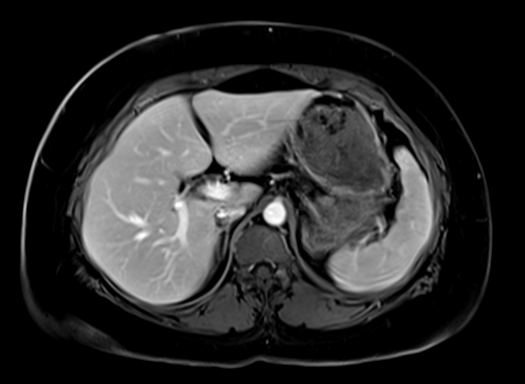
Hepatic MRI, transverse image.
Portal venous phase T1 with fat suppression.
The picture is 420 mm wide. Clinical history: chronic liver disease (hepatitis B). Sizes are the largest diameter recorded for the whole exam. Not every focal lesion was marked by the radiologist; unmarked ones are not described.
Lesion of 14 mm in segment 5. It shows no washout in the portal venous phase and shows no capsule. Reading of the full exam: LI-RADS LR-2. Final label: hemangioma.